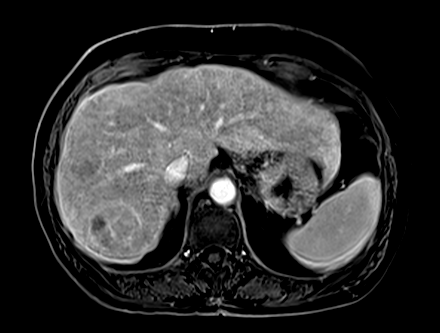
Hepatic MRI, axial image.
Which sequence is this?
Delayed phase T1 with fat suppression.
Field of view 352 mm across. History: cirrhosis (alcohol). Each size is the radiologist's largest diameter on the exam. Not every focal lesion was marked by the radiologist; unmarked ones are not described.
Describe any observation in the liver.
There is a 30 mm lesion in segment 7. It is darker than the liver in the delayed phase (washout). The radiologist also recorded an enhancing capsule in the delayed phase.